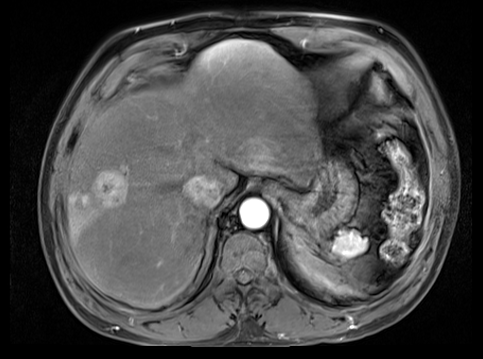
MRI of the liver, axial image.
T1 fat-sat after contrast, arterial phase.
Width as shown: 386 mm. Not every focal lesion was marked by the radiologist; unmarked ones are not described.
Findings: This image shows a 21 mm segment 8 lesion. It enhances more than the liver in the arterial phase. There is a 37 mm segment 8 lesion. It shows arterial phase hyperenhancement.
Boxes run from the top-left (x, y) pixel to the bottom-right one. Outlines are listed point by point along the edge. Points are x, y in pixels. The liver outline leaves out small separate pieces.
Bounding box of the 21 mm lesion in segment 8: (73, 190) to (94, 209). Position of the 37 mm lesion in segment 8: (90, 170) to (127, 205).
Summary: Whole exam. The 21 mm lesion in segment 8: LR-5, HCC by imaging. The 37 mm lesion in segment 8: LR-5, biopsy-proven HCC.
The outline of the liver runs through 225,43 261,45 271,54 287,62 298,78 302,81 306,88 308,120 314,134 314,150 316,159 313,167 303,182 286,172 273,173 248,171 236,165 227,163 221,167 226,173 232,175 235,179 229,186 224,186 216,177 204,172 191,176 181,188 183,198 192,206 201,206 205,211 201,240 196,258 185,280 173,292 160,299 138,300 113,292 106,288 94,276 82,259 81,252 78,247 78,241 72,226 70,190 76,159 82,144 103,115 116,103 147,87 156,85 187,84 193,78 197,64 202,56 213,48.